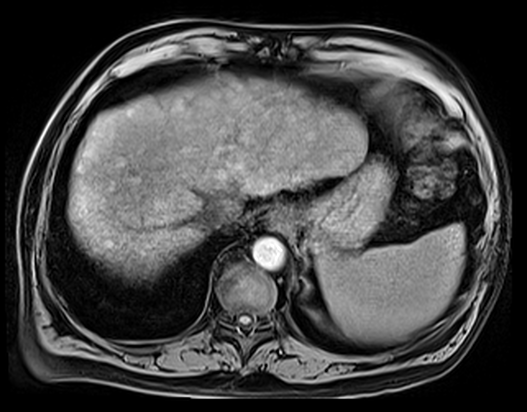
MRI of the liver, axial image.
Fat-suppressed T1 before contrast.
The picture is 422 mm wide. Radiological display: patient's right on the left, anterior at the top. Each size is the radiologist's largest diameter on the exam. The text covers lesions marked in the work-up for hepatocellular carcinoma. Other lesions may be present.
IMPRESSION: This patient had no HCC. The liver is cirrhotic.